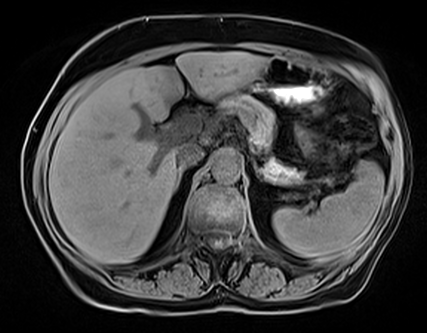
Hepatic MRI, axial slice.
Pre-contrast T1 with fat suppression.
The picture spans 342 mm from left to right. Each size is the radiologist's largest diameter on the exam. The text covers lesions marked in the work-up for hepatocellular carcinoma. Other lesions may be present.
Conclusion: This patient had no HCC. Known cirrhosis.